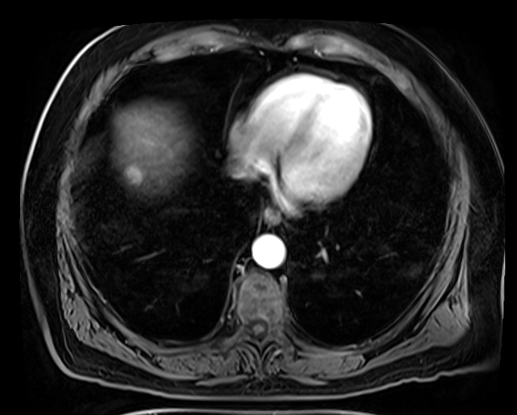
Hepatic MRI, axial slice.
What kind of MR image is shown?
Fat-suppressed T1, arterial phase.
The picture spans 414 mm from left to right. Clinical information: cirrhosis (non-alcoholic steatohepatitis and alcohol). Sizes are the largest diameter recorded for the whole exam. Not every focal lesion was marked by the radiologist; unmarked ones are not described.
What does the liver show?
This image shows a lesion of 1.9 cm in segment 8. It is hyperenhancing in the arterial phase. It is cut away from its widest part here.
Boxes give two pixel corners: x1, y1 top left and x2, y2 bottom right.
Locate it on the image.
Bounding box of the lesion: x1=129 y1=168 x2=140 y2=181.